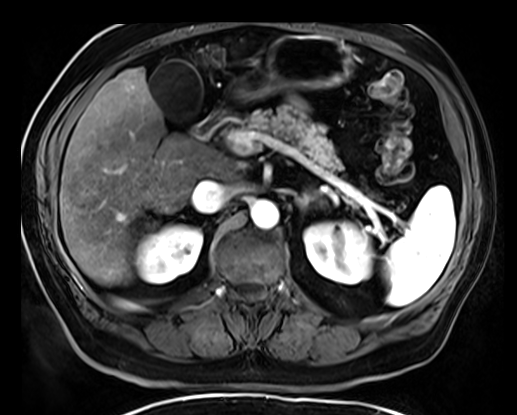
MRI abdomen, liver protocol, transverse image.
Arterial phase T1 with fat suppression.
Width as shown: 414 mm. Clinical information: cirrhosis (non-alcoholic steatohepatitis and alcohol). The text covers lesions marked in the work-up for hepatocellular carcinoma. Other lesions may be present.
FINDINGS: There is an observation of 12 mm in segment VI. It enhances more than the liver in the arterial phase. This slice passes off its center.
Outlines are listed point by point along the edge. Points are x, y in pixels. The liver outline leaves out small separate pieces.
IMPRESSION: Reading of the full exam: LR-5, definitely HCC. Diagnosed as hepatocellular carcinoma on imaging.
Liver outline: 141,67 141,76 144,85 160,114 159,119 163,128 163,132 158,138 152,151 150,161 151,162 156,157 169,139 177,136 188,142 193,142 225,159 231,164 233,175 230,178 215,176 197,177 191,184 183,201 171,211 161,211 150,205 141,205 141,214 128,225 133,239 129,258 126,264 128,268 128,278 124,281 109,283 104,282 99,277 93,276 85,270 77,260 72,249 63,214 63,167 76,126 82,118 90,101 99,89 103,84 117,78 122,73 126,71 133,71.